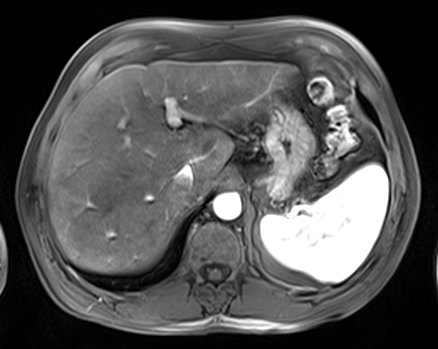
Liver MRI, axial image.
T1 fat-sat after contrast, arterial phase.
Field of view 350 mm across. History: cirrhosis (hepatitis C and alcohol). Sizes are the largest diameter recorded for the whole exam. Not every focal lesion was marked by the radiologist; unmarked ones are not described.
FINDINGS: This image shows a 32 mm segment 7 observation. It shows arterial phase hyperenhancement. It is cut away from its widest part here.
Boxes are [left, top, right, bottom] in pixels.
Bounding box of the observation: [169, 181, 194, 207].
IMPRESSION: On the whole exam it was read as LR-5, definitely HCC. Biopsy: moderately differentiated hepatocellular carcinoma.